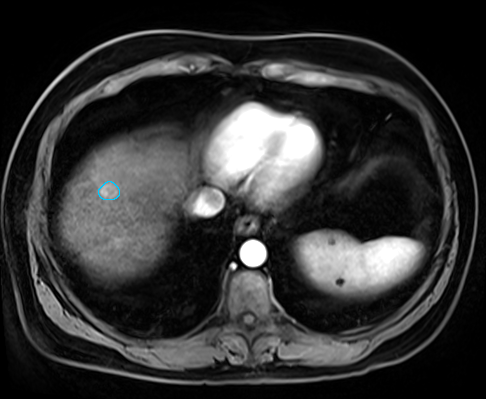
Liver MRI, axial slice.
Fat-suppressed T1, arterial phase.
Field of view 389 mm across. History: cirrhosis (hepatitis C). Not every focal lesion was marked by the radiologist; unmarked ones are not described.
Description: There is a nodule of 14 mm in segment 8. It shows arterial phase hyperenhancement.
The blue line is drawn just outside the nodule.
IMPRESSION: With all sequences, the radiologist's category is LR-4, probably HCC. The radiologist's working diagnosis was a dysplastic nodule.